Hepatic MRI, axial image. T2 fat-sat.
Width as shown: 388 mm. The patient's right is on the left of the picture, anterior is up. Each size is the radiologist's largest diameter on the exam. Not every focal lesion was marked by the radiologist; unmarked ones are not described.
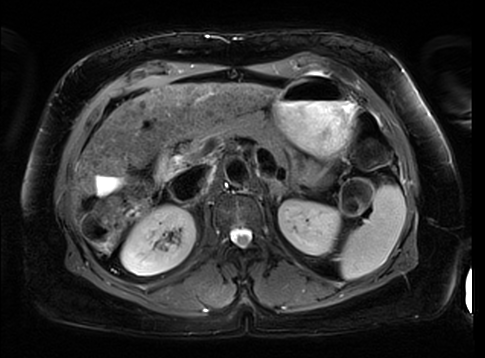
FINDINGS: A 3.0 cm lesion in segment V is seen. It is visible on T2.
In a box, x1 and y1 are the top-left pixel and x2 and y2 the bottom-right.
The lesion lies within x1=95 y1=197 x2=120 y2=223.
Impression: On the whole exam it was read as LR-5, definitely HCC. Biopsy: well differentiated hepatocellular carcinoma.